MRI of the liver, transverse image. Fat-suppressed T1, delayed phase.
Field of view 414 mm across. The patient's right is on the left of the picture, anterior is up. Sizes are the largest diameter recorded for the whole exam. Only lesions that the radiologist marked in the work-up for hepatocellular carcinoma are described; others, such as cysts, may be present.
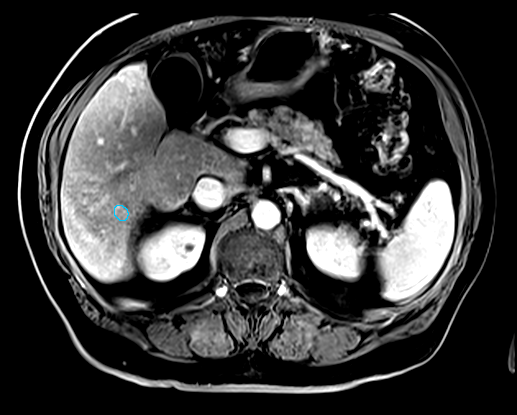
{"findings": "There is a 12 mm segment 6 lesion. It has nearly the same signal as the liver in the delayed phase and shows no capsule. This slice passes off its center. The radiologist also recorded washout in the delayed phase, which is at most subtle on this image.",
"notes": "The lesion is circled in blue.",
"impression": "Reading of the full exam: LI-RADS LR-5. Diagnosed as hepatocellular carcinoma on imaging."}